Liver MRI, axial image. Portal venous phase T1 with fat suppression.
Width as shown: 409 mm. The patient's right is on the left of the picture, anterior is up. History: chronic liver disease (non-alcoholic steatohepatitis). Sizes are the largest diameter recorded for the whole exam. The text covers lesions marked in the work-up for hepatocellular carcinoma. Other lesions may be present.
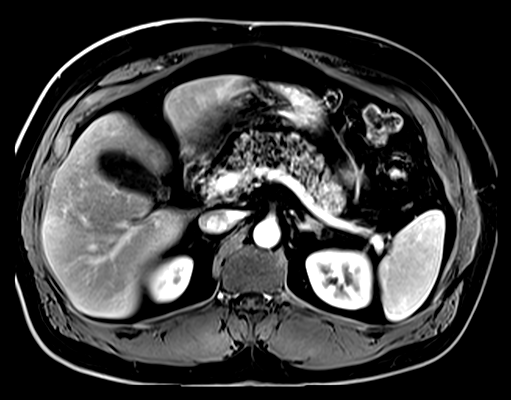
Conclusion: This patient had no HCC.
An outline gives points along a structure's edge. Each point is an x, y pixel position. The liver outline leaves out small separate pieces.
The outline of the liver runs through 111,113 120,113 127,116 144,137 156,145 169,158 169,167 165,170 157,170 123,148 101,147 94,155 95,168 101,179 115,190 140,196 150,203 148,209 137,219 139,221 143,221 163,209 173,209 181,212 193,213 193,216 189,218 181,234 175,240 156,251 147,260 140,274 136,309 128,315 98,315 81,308 68,292 65,282 62,281 52,262 45,244 46,207 48,205 49,194 54,185 57,174 68,160 68,157 73,152 74,147 82,135 96,121. A separate part of the liver in this plane: 217,77 240,77 240,83 231,92 221,97 212,106 210,106 207,111 189,126 178,131 168,115 168,98 170,93 177,87 190,82 196,80 215,79.